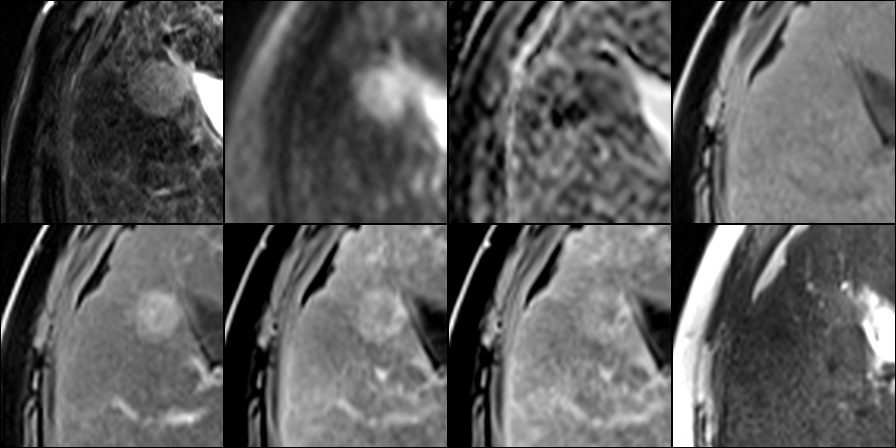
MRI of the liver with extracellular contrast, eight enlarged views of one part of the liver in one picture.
Tiles from left to right. Upper row: fat-suppressed T2; high-b DWI; ADC map; pre-contrast T1. Lower row: arterial phase; portal venous phase; delayed phase; T2 HASTE.
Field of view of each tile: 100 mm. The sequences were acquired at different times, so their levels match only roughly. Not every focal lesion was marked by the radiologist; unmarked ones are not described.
There is a 48 mm observation in segment 5. It is hyperintense on T2. It is markedly hyperintense on high b-value diffusion. It enhances more than the liver in the arterial phase. It is brighter than the liver in the portal venous phase. It has nearly the same signal as the liver in the delayed phase. It cannot be told from the liver on the ADC map or on pre-contrast T1. An enhancing capsule was recorded for this lesion. Washout was recorded for this lesion and is subtle at most on these views. These views pass off its widest part.
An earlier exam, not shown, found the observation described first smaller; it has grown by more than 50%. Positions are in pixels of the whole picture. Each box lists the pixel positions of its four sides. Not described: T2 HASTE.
On the high-b DWI tile, the observation lies within left=354, top=59, right=416, bottom=121. LI-RADS category LR-5 (definitely HCC). Biopsy showed well differentiated hepatocellular carcinoma.